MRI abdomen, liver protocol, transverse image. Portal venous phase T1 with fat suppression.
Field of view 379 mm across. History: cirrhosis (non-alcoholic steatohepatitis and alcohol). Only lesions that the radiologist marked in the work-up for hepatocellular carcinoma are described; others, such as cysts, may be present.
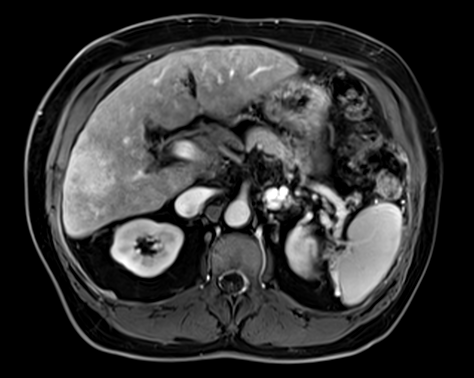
A lesion of 6.3 cm in segments 5, 6, 7 and 8 is seen. It stays brighter than the liver in the portal venous phase (no washout) and shows no capsule.
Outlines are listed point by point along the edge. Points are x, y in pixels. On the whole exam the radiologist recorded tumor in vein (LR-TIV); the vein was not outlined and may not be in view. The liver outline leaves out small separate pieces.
Liver outline: 195,52 267,52 288,59 294,64 294,68 283,76 263,86 227,117 219,117 208,110 203,110 201,108 200,80 191,67 187,73 187,91 199,110 182,122 178,122 173,125 166,125 144,110 141,113 140,123 138,126 137,147 137,168 138,174 141,178 150,179 165,173 184,172 191,175 191,179 186,184 178,187 172,192 166,193 159,203 153,208 128,212 120,217 111,217 102,223 86,229 82,233 71,233 68,217 66,215 66,174 71,166 75,150 81,143 84,135 105,102 117,90 148,68 177,56 188,55.